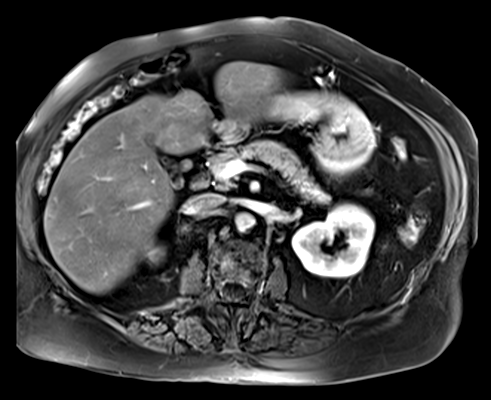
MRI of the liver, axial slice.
Portal venous phase T1 with fat suppression.
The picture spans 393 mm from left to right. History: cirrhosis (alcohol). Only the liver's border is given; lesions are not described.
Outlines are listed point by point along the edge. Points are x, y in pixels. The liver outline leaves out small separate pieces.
The outline of the liver runs through (173, 92) (193, 93) (195, 98) (204, 106) (208, 123) (208, 135) (205, 138) (204, 145) (193, 153) (184, 156) (168, 157) (168, 174) (174, 190) (171, 208) (167, 213) (165, 220) (153, 236) (146, 251) (121, 287) (110, 293) (91, 293) (86, 291) (80, 286) (75, 278) (56, 261) (41, 235) (41, 205) (49, 188) (50, 180) (59, 168) (62, 157) (90, 126) (103, 118) (110, 117) (128, 106) (134, 105) (141, 99) (158, 98) (166, 93). A separate part of the liver in this plane: (245, 62) (268, 63) (276, 69) (283, 78) (285, 78) (285, 83) (279, 95) (267, 107) (261, 109) (256, 114) (253, 114) (242, 123) (232, 126) (230, 125) (230, 105) (217, 94) (215, 86) (217, 83) (217, 77) (223, 66) (231, 66).